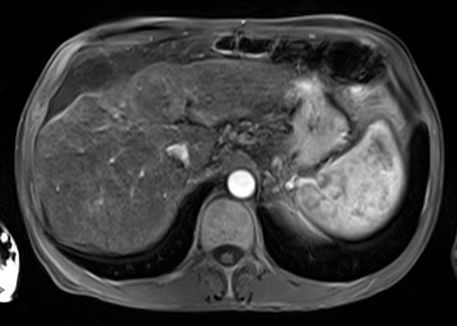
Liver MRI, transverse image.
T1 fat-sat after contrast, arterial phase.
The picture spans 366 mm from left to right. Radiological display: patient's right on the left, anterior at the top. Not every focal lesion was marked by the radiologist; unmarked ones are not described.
Summary: This patient had no HCC. Background: cirrhosis.